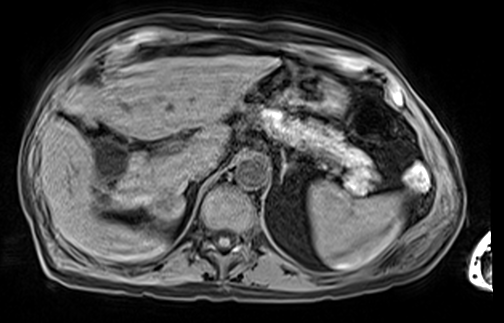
Hepatic MRI, axial slice.
Fat-suppressed T1 before contrast.
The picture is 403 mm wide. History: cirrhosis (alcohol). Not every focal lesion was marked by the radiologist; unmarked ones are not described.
Description: There is a 35 mm segment VII lesion. It is visible on pre-contrast T1. This slice passes off its center.
Summary: Reading of the full exam: LR-5 (definitely HCC). Biopsy showed well differentiated hepatocellular carcinoma.